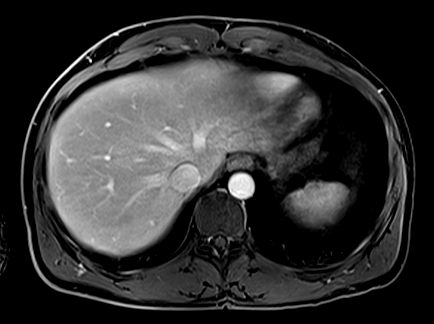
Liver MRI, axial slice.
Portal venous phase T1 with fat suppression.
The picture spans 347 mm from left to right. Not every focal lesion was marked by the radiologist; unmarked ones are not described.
No HCC was found on this exam. Chronic liver disease without cirrhosis.
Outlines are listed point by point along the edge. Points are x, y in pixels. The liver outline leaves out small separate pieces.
Liver outline: (206, 62) (221, 63) (239, 74) (248, 98) (249, 108) (254, 122) (254, 133) (252, 138) (240, 147) (227, 148) (224, 150) (217, 166) (204, 179) (201, 177) (197, 164) (190, 160) (177, 166) (171, 172) (168, 178) (168, 184) (173, 191) (177, 191) (180, 194) (180, 204) (177, 212) (165, 230) (146, 246) (125, 252) (106, 252) (97, 249) (90, 243) (84, 242) (83, 239) (68, 226) (57, 208) (54, 197) (54, 185) (51, 177) (51, 149) (56, 135) (56, 130) (62, 118) (90, 92) (112, 80) (145, 74) (151, 71) (158, 71) (160, 69) (175, 68) (177, 66) (190, 65) (192, 63).